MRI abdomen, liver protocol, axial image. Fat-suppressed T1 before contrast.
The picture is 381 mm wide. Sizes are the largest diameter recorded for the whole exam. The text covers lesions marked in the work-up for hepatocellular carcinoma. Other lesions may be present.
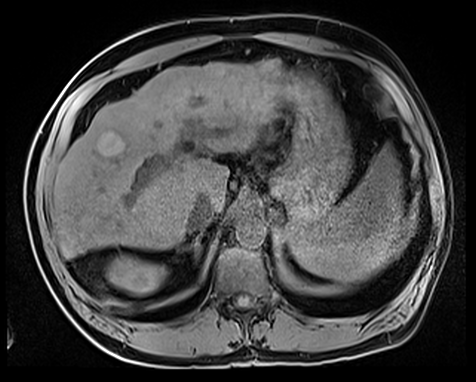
A 28 mm segment VIII observation is seen. It is brighter than the liver on pre-contrast T1. With all sequences, the radiologist's category is LR-5, definitely HCC. HCC by imaging criteria.